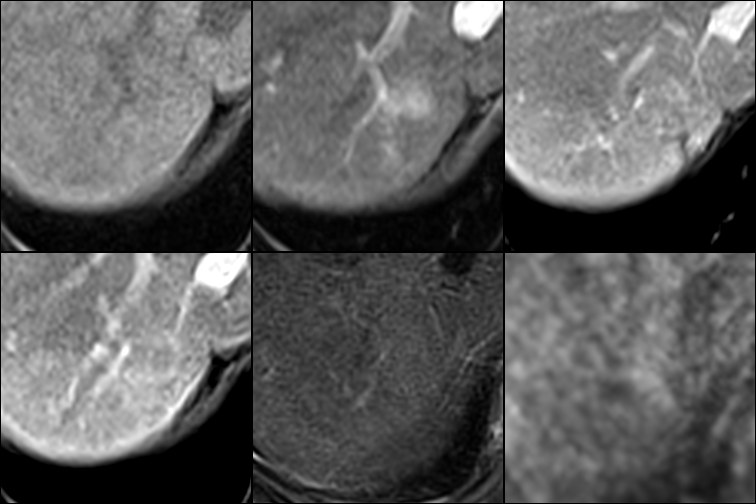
Liver MRI with an extracellular gadolinium agent, six enlarged views of one part of the liver in one picture.
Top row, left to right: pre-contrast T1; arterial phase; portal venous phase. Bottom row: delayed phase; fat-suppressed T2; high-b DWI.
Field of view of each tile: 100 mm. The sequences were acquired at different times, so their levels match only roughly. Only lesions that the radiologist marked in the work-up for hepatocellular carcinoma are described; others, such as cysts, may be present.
FINDINGS: A 28 mm segment 7 lesion is seen. It shows arterial phase hyperenhancement. It shows subtle washout in the portal venous phase and shows no capsule. It shows subtle washout in the delayed phase. It is mildly hyperintense on T2. It cannot be told from the liver on pre-contrast T1 or on high b-value diffusion.
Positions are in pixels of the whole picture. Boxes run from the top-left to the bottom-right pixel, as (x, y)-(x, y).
On the delayed phase tile, the 28 mm lesion in segment 7 lies within (135, 328)-(177, 380).
IMPRESSION: 28 mm segment 7 lesion. LR-5 (definitely HCC). Biopsy: well differentiated hepatocellular carcinoma. A further 12 mm segment 7 lesion is also in view (LR-3, presumed dysplastic nodule).